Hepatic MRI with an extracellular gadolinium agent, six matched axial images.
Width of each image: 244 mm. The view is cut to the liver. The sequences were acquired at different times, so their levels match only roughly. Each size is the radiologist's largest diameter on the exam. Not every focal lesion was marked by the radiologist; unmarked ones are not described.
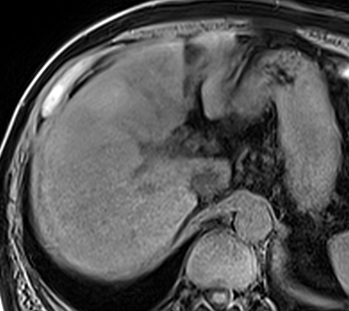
(1/6) Unenhanced T1 fat-sat. An observation of 35 mm in segment 8 is about isointense to the liver on pre-contrast T1.
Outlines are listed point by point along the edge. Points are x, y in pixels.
The outline of the 35 mm observation in segment 8 runs through 76,105 88,105 97,116 97,122 93,125 69,123 69,116.
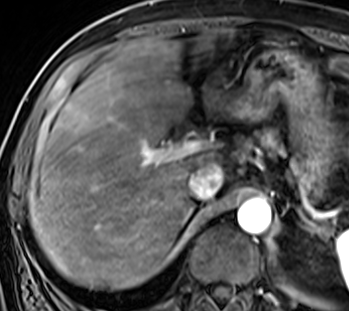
(2/6) Arterial phase T1 with fat suppression. The 35 mm observation in segment 8 enhances more than the liver in the arterial phase. Outline of the 35 mm observation in segment 8: 67,103 71,104 78,110 84,111 88,115 89,126 87,129 76,133 71,132 66,128 56,126 63,115 64,105.
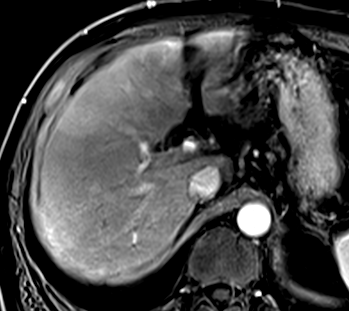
(3/6) T1 fat-sat after contrast, portal venous phase. The 35 mm observation in segment 8 is brighter than the liver in the portal venous phase and shows no capsule. Outline of the 35 mm observation in segment 8: 75,107 82,107 98,118 98,124 85,135 73,135 62,129 55,129 56,119 67,109 73,109.
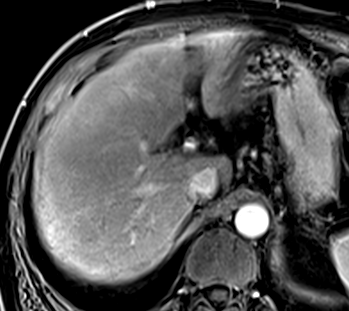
(4/6) Delayed phase T1 with fat suppression. The 35 mm observation in segment 8 is brighter than the liver in the delayed phase. The outline of the 35 mm observation in segment 8 runs through 82,105 89,105 93,111 93,132 91,134 76,134 71,122 66,120 66,110 75,109.
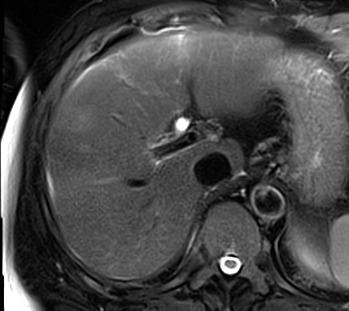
(5/6) Fat-suppressed T2. The 35 mm observation in segment 8 is slightly brighter than the liver on T2. Outline of the 35 mm observation in segment 8: 86,105 96,108 96,119 92,128 72,131 64,126 55,126 55,119 60,108.
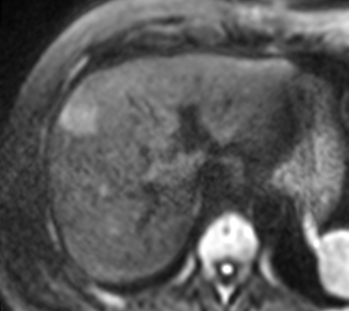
(6/6) DWI at high b-value (b = 800 s/mm²). The 35 mm observation in segment 8 is hyperintense on high b-value diffusion. The outline of the 35 mm observation in segment 8 runs through 71,104 95,104 100,109 98,117 94,121 94,126 98,130 97,135 80,135 60,123 60,116 63,108 67,108.
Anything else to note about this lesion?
The radiologist also recorded washout, which is hard to see on these images.
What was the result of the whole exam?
35 mm segment 8 observation. Major LI-RADS features recorded: arterial phase hyperenhancement and washout. Further features on the exam: fat in the lesion. LI-RADS category LR-5 (definitely HCC). Biopsy: well differentiated hepatocellular carcinoma. Another marked finding is an observation of 9 mm in segment 8 (LR-4, presumed dysplastic nodule).